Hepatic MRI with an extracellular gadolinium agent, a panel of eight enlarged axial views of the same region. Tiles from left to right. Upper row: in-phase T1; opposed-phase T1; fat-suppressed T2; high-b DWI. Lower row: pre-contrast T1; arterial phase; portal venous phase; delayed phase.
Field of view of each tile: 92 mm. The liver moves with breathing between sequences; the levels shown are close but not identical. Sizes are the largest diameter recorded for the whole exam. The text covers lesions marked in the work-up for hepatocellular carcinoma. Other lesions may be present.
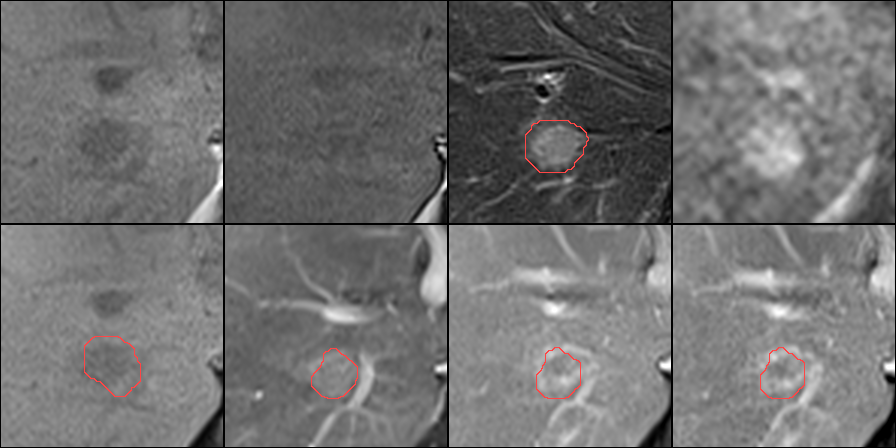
Description: There is a 30 mm lesion in segment 7. It is brighter than the liver on T2. It is hypointense on pre-contrast T1. It enhances more than the liver in the arterial phase. It has nearly the same signal as the liver in the portal venous phase. It is about isointense to the liver in the delayed phase and has an enhancing capsule. Washout was recorded for this lesion and is subtle at most on these views. These views pass off its widest part.
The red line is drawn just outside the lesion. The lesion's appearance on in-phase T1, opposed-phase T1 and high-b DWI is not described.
IMPRESSION: 30 mm lesion in segment 7. LI-RADS LR-5. Tissue diagnosis: poorly differentiated HCC.